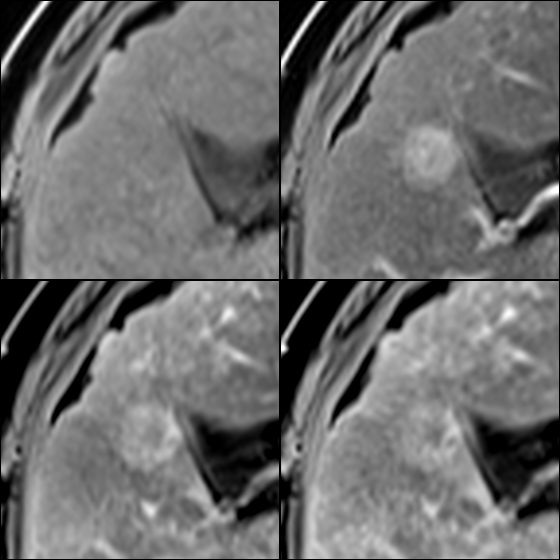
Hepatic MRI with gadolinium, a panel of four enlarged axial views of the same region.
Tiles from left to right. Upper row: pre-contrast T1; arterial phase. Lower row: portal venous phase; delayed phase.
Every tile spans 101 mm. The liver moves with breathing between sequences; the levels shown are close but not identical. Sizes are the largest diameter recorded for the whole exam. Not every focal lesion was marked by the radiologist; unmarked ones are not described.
FINDINGS: This image shows a 48 mm observation in segment 5. It enhances more than the liver in the arterial phase. It is brighter than the liver in the portal venous phase. It is about isointense to the liver in the delayed phase. It has no correlate on pre-contrast T1. An enhancing capsule was recorded for this lesion. Washout was recorded for this lesion and is subtle at most on these views. These views pass off its widest part.
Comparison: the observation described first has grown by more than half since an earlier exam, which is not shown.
IMPRESSION: 48 mm observation in segment 5. Major features: arterial phase hyperenhancement, washout, an enhancing capsule and threshold growth. LR-5 (definitely HCC). Tissue diagnosis: well differentiated HCC.